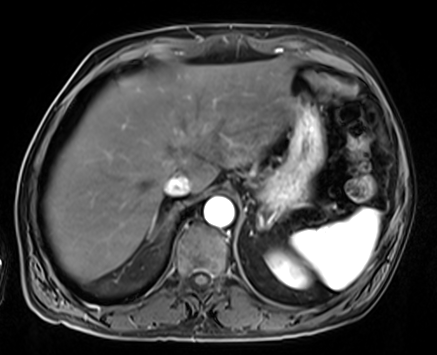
MRI of the liver, axial image.
Arterial phase T1 with fat suppression.
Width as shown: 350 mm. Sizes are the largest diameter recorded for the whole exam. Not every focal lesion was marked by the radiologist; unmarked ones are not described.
- Impression: This patient had no HCC. No cirrhosis was recorded.
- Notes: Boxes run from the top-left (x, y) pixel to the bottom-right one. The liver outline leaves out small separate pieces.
The liver lies within (52, 61) to (289, 275).